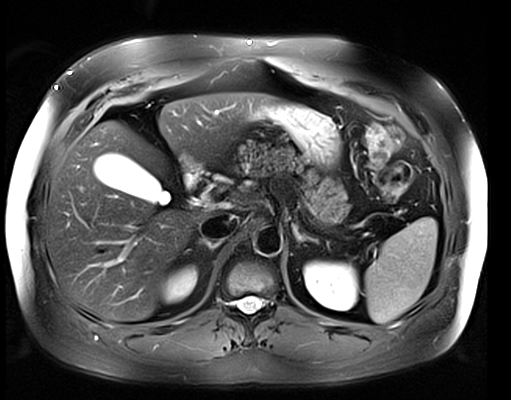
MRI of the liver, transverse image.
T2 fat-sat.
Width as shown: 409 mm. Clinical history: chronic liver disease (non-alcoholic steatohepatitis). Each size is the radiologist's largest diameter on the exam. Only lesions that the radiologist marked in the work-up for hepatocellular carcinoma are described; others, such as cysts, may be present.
- Impression: No HCC was found on this exam.
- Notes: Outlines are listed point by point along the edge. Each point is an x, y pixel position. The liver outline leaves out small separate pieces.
Liver outline: 109,123 117,124 130,132 142,143 163,154 164,162 167,166 167,176 158,175 149,168 142,159 137,158 124,150 111,148 109,150 100,151 89,162 88,170 92,180 101,188 152,206 150,214 142,219 136,225 137,227 141,227 165,212 183,212 192,223 192,228 188,237 167,259 163,266 163,270 160,273 156,285 155,301 152,309 146,315 137,319 114,317 101,312 72,292 62,281 61,274 54,262 53,254 51,252 50,219 51,200 53,198 54,186 61,174 70,164 70,160 78,149 97,129. Another part of it: 250,93 286,98 297,104 267,103 254,108 244,118 238,129 232,135 227,146 213,159 204,159 193,154 187,148 175,151 168,143 159,125 161,116 176,101 183,101 185,99 198,98 200,96 207,95 247,95.